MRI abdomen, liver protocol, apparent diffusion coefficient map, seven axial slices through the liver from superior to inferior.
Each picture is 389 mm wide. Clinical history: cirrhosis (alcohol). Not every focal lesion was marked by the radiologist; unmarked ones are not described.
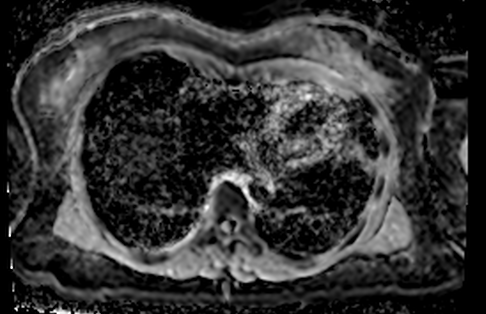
(1/7)
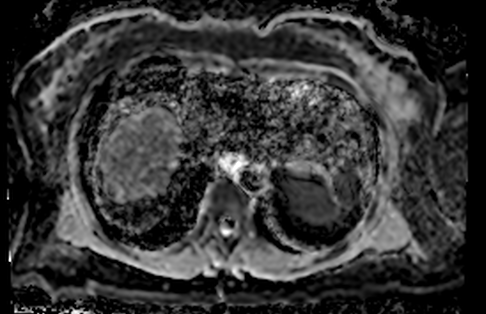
(2/7)
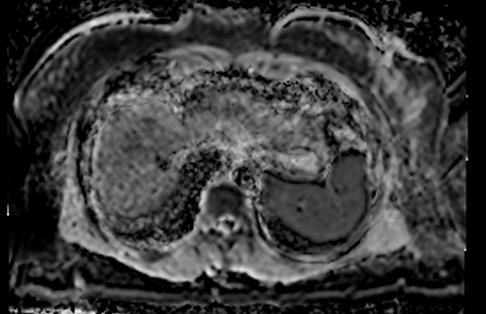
(3/7)
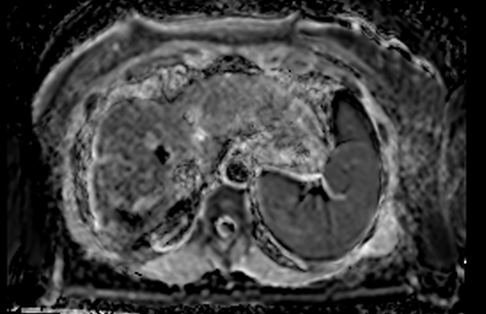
(4/7)
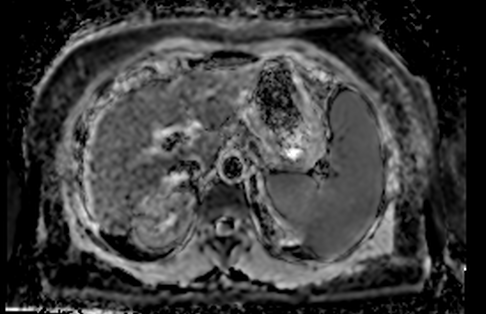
(5/7)
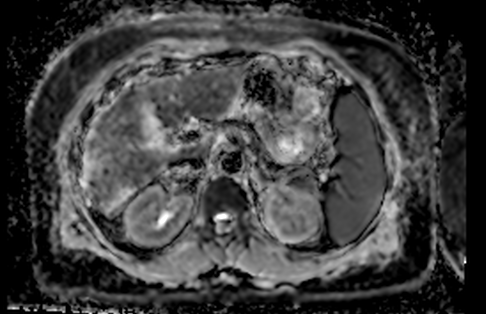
(6/7) A 13 mm segment 5 lesion is dark on the ADC map.
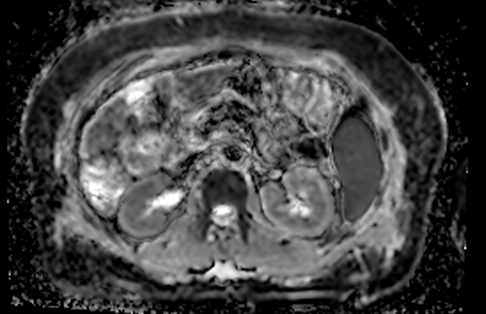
(7/7)
The 11 mm lesion in segment 8 has no correlate on the ADC map. Marked on the whole exam (two): 11 mm segment 8 lesion, LR-3, presumed dysplastic nodule; 13 mm segment 5 lesion, LR-4, biopsy-proven HCC. Single tumor, very early stage by the Barcelona criteria. Background liver as recorded for the exam: extensive cirrhotic distortion and a nodular contour.